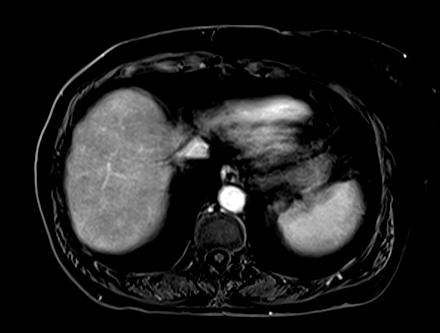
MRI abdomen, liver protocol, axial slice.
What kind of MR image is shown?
Portal venous phase T1 with fat suppression.
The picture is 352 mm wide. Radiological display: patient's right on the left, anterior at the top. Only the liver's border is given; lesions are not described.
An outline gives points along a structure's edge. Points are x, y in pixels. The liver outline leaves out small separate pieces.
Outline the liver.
The liver's border passes through 120,90 130,90 143,95 156,108 167,124 173,127 178,127 186,134 186,136 174,151 180,154 181,157 178,162 174,164 171,172 171,178 166,184 166,211 162,221 135,246 120,249 103,249 87,242 80,235 72,218 71,196 69,194 68,187 69,160 71,158 72,143 83,121 108,96. Another part of it: 328,154 328,163 325,168 324,177 312,190 304,191 303,183 296,183 288,180 276,180 268,183 259,182 263,179 273,179 291,173 301,166.